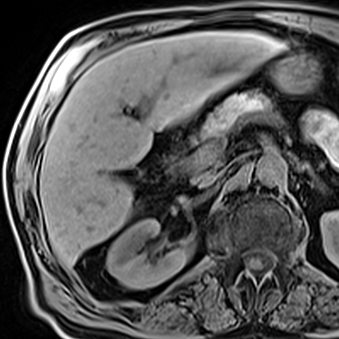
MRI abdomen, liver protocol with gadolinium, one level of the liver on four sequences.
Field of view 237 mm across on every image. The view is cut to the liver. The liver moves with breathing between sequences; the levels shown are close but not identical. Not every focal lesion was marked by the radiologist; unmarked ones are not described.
Image 1 of 4: Fat-suppressed T1 before contrast.
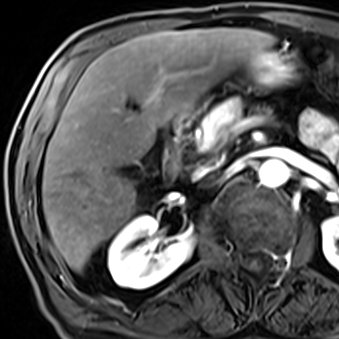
Image 2 of 4: Fat-suppressed T1, arterial phase.
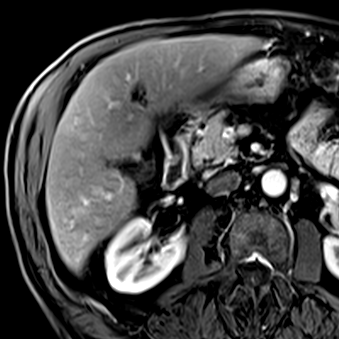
Image 3 of 4: T1 fat-sat after contrast, portal venous phase.
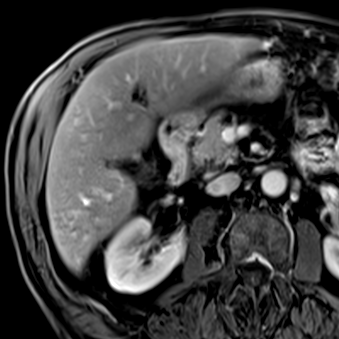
Image 4 of 4: Delayed phase T1 with fat suppression.
No hepatocellular carcinoma was diagnosed in this patient. The liver is cirrhotic.